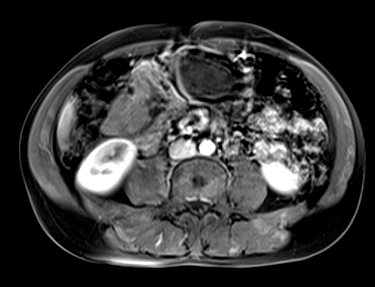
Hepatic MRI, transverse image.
Portal venous phase T1 with fat suppression.
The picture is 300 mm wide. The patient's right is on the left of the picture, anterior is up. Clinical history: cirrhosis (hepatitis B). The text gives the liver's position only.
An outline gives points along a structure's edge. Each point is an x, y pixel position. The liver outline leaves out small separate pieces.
Liver outline: (70, 99) (73, 99) (74, 119) (71, 128) (64, 135) (59, 123) (59, 116) (62, 108).